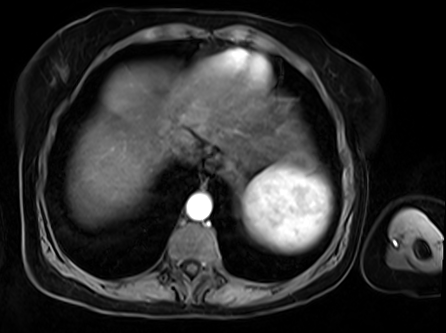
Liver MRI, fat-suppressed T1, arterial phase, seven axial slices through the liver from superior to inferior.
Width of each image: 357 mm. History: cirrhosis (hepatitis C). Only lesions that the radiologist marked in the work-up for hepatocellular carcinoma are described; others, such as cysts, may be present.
Image 1
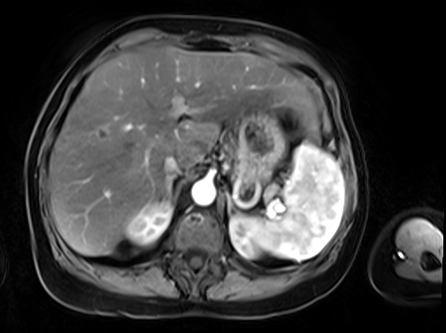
Image 2: A nodule of 12 mm in segment 8 shows peripheral arterial enhancement.
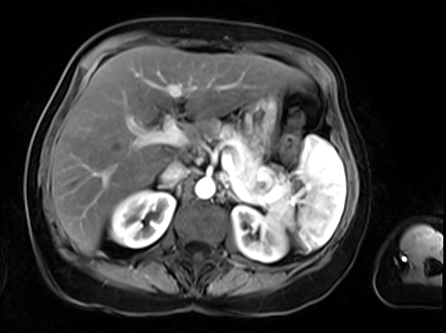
Image 3
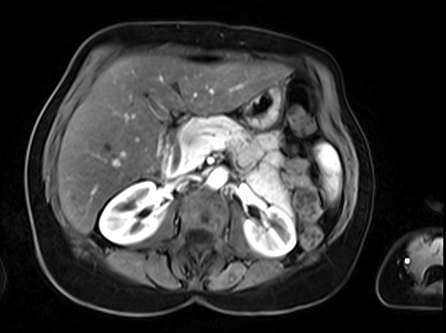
Image 4
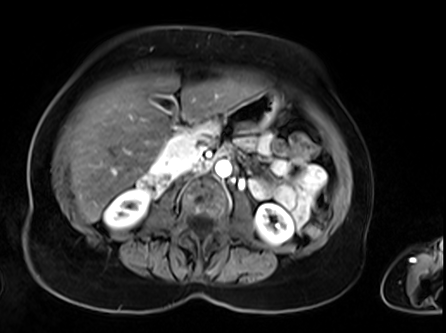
Image 5
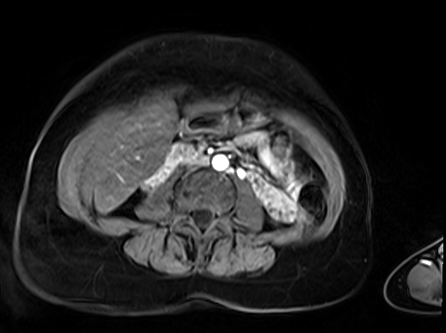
Image 6
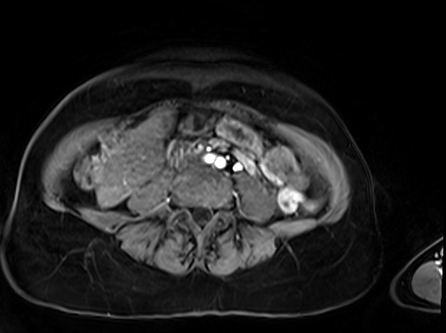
Image 7
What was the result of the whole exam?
Marked on the whole exam (one): nodule of 12 mm in segment 8, LR-4, biopsy-proven HCC. Recorded pattern: single tumor; Barcelona criteria: very early stage. Background liver as recorded for the exam: mild cirrhotic distortion and varices as a sign of portal hypertension.